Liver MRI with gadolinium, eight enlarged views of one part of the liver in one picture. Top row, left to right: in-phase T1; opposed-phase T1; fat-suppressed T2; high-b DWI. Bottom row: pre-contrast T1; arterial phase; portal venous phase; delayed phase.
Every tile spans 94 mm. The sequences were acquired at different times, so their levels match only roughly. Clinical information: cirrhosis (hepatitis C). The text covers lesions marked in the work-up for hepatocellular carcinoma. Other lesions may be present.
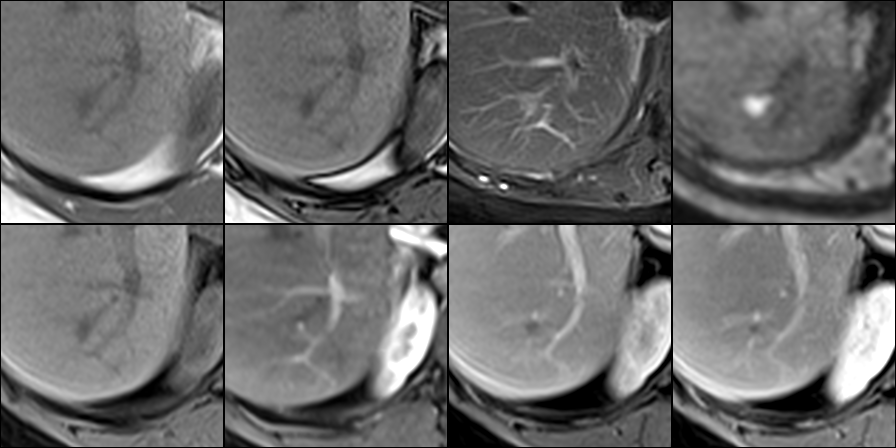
Reading: There is a 14 mm segment VI lesion. It is brighter than the liver on T2. It is hyperintense on high b-value diffusion. It is darker than the liver on pre-contrast T1. It is about isointense to the liver in the arterial phase. It washes out in the portal venous phase. It is darker than the liver in the delayed phase (washout).
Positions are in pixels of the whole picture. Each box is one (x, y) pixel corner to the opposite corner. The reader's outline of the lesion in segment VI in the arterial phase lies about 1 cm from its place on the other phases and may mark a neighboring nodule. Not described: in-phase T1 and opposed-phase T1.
Position of the lesion on the portal venous phase tile: (523, 319) to (541, 338).
Conclusion: 14 mm lesion in segment VI. LI-RADS LR-M. Biopsy showed moderately differentiated hepatocellular carcinoma.